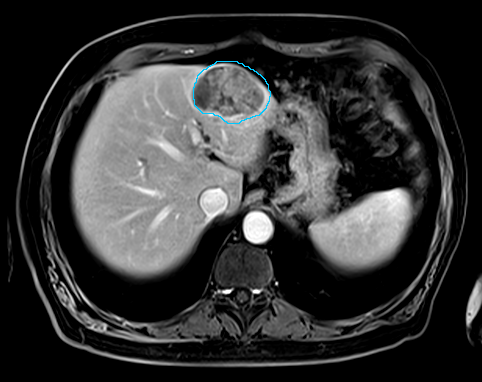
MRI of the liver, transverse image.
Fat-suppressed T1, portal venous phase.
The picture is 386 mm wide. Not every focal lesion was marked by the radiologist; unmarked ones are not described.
Description: Lesion of 62 mm in segments II and III. It washes out in the portal venous phase. An enhancing capsule in the portal venous phase was recorded for this lesion.
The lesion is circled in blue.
Summary: With all sequences, the radiologist's category is LI-RADS category LR-5 (definitely HCC). Diagnosed as hepatocellular carcinoma on imaging.